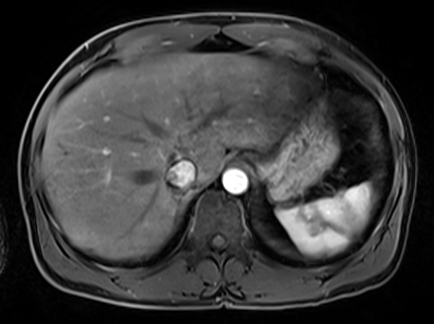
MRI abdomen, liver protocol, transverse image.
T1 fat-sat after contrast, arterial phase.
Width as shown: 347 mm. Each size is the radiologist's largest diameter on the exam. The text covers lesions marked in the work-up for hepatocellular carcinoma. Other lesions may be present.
No hepatocellular carcinoma was diagnosed in this patient. Chronic liver disease without cirrhosis.
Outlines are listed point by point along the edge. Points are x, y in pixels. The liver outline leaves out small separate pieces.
The outline of the liver runs through 222,55 239,56 270,62 279,71 288,74 296,84 298,90 286,111 284,133 277,144 272,149 262,149 239,143 221,142 221,153 223,155 219,159 216,173 208,182 202,185 200,185 200,182 198,181 199,164 196,159 189,156 181,156 172,161 162,174 161,182 177,194 178,206 164,236 158,245 149,252 112,257 95,253 76,242 70,234 51,198 47,179 49,138 64,104 74,93 103,72 112,71 126,65 157,58 173,56.